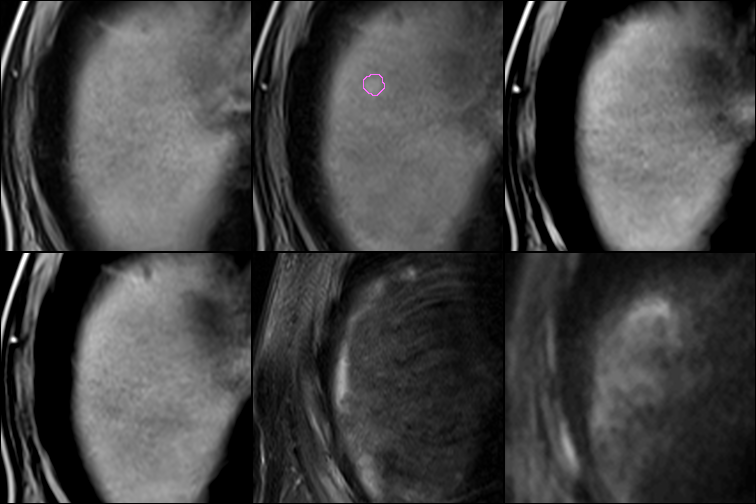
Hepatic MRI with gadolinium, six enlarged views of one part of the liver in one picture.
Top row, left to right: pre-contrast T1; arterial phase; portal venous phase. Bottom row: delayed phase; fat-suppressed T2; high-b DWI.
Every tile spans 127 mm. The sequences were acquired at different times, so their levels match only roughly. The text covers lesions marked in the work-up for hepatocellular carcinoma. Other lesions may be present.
Findings: This image shows a 9 mm segment VIII observation. It shows arterial phase hyperenhancement. It has no correlate on pre-contrast T1.
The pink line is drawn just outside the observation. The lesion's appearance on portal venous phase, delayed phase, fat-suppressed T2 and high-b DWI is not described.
IMPRESSION: Observation of 9 mm in segment VIII. LI-RADS category LR-4 (probably HCC). The radiologist's working diagnosis was a dysplastic nodule.